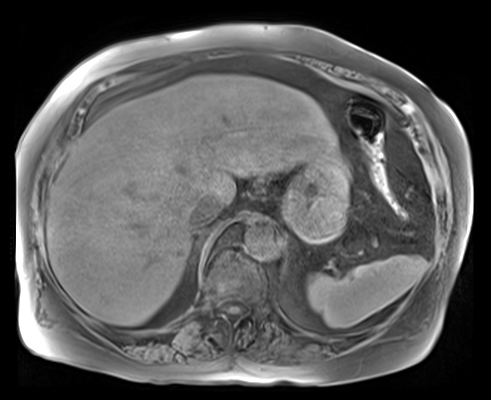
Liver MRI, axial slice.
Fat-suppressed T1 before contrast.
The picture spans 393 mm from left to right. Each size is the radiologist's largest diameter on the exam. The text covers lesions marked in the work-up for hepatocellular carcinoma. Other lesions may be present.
A 12 mm segment VI lesion is seen. It can be seen on pre-contrast T1.